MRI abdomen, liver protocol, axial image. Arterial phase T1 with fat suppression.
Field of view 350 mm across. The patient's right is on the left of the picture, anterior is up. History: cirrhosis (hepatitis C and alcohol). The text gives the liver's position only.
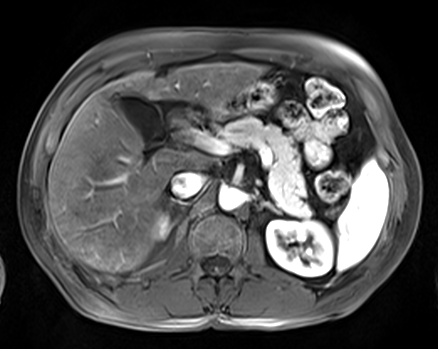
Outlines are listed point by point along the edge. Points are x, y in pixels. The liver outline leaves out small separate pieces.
Liver outline: (200, 65) (247, 65) (267, 69) (244, 88) (232, 93) (215, 105) (203, 103) (195, 98) (150, 98) (141, 93) (135, 95) (121, 93) (113, 99) (120, 115) (126, 119) (133, 133) (136, 134) (140, 143) (140, 155) (144, 159) (168, 151) (170, 153) (197, 153) (203, 156) (208, 164) (201, 167) (176, 167) (167, 176) (160, 188) (160, 200) (157, 213) (153, 219) (148, 251) (136, 264) (128, 269) (114, 269) (104, 268) (89, 261) (67, 242) (52, 209) (52, 175) (55, 162) (62, 141) (69, 131) (74, 117) (97, 91) (114, 82) (121, 82) (143, 74) (150, 74) (148, 79) (151, 82) (165, 82) (173, 72) (193, 69).